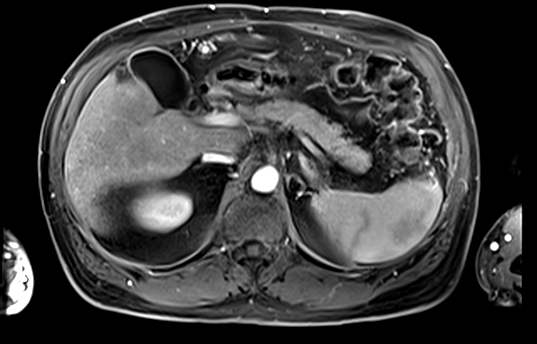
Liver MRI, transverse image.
T1 fat-sat after contrast, portal venous phase.
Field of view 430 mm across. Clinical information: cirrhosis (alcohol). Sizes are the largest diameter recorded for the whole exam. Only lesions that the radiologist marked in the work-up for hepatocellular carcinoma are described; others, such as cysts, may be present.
Findings: This image shows a 34 mm segment 5 mass. It shows washout in the portal venous phase. An enhancing capsule in the portal venous phase was recorded for this lesion.
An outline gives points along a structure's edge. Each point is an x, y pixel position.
The outline of the mass runs through (140, 139) (151, 139) (158, 143) (162, 153) (162, 161) (153, 168) (134, 170) (127, 162) (127, 159) (124, 155) (126, 146) (131, 141) (138, 141).
Conclusion: Reading of the full exam: LI-RADS LR-5. Biopsy: well differentiated hepatocellular carcinoma.